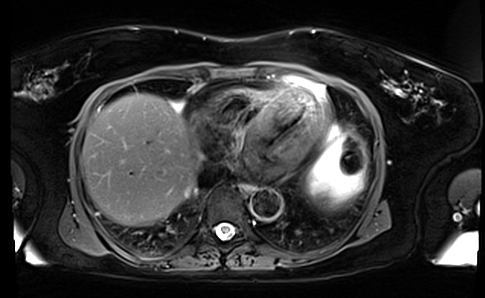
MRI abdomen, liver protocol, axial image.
Fat-suppressed T2.
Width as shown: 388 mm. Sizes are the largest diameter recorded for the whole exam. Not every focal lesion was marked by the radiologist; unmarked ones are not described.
No HCC was found on this exam. No cirrhosis was recorded.